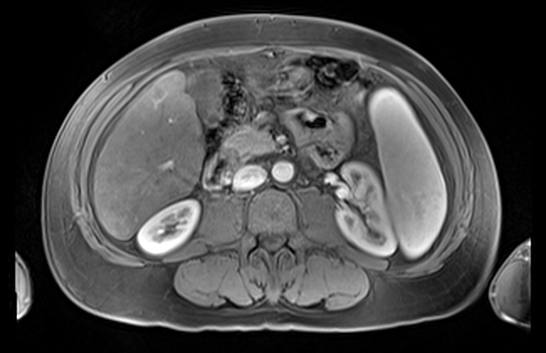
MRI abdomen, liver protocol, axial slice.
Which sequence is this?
T1 fat-sat after contrast, arterial phase.
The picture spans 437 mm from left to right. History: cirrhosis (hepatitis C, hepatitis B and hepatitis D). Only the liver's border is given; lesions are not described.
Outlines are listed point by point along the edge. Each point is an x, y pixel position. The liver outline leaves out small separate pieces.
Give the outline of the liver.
The outline of the liver runs through 160,72 178,72 183,74 191,88 197,118 204,137 204,184 197,194 187,197 172,197 156,206 143,223 132,232 130,239 117,239 115,241 111,241 106,227 101,221 101,216 97,207 96,161 104,147 108,133 112,129 121,110 129,103 139,88 149,82.